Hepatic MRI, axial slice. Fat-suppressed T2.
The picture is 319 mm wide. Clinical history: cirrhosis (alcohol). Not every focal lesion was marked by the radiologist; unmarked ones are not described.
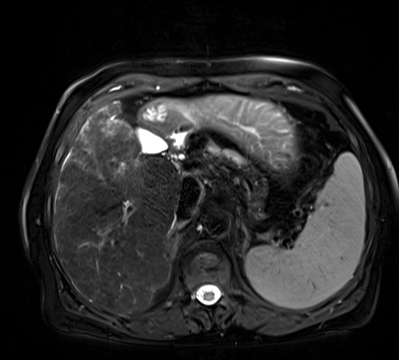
No HCC was found on this exam.